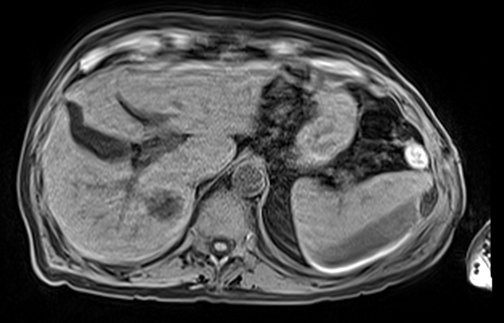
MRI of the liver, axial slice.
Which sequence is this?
Pre-contrast T1 with fat suppression.
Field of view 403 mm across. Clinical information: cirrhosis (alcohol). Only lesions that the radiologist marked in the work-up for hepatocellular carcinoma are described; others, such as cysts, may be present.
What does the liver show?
There is a 3.5 cm segment VII mass. It is hypointense on pre-contrast T1.
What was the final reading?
Reading of the full exam: LR-5 (definitely HCC). Biopsy: well differentiated hepatocellular carcinoma.